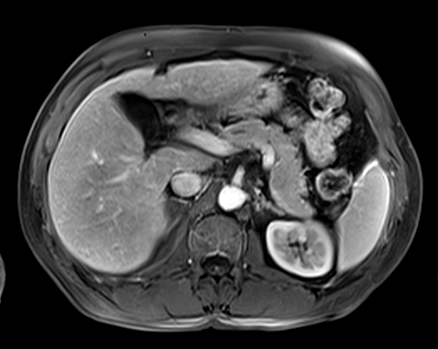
Hepatic MRI, transverse image.
Portal venous phase T1 with fat suppression.
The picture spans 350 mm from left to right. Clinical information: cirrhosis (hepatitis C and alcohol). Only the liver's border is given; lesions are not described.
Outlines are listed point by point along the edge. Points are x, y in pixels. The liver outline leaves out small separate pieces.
Liver outline: 207,62 256,64 265,65 267,68 257,78 240,86 231,94 215,98 200,98 189,95 154,95 136,88 126,88 116,95 118,109 135,131 140,146 140,155 143,159 172,150 179,153 190,151 199,153 205,158 211,159 212,162 205,167 188,167 187,165 176,167 160,185 160,207 158,209 155,239 150,252 143,261 136,266 125,269 104,268 92,264 67,239 55,218 52,207 52,171 55,155 65,133 74,121 74,117 85,102 97,91 124,74 153,67 150,79 158,80 164,79 171,69 179,65 205,64.